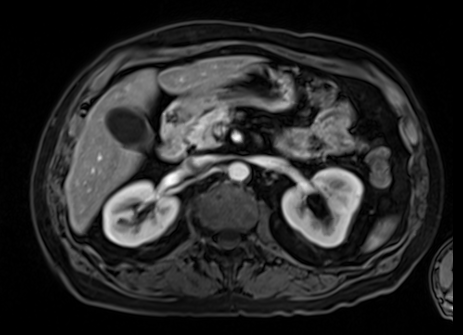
MRI abdomen, liver protocol, axial image.
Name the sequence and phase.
Arterial phase T1 with fat suppression.
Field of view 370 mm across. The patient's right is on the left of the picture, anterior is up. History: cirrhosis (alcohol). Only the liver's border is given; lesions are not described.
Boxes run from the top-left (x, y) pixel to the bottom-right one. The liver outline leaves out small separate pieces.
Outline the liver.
Bounding box of the liver: (67, 54) to (251, 231).